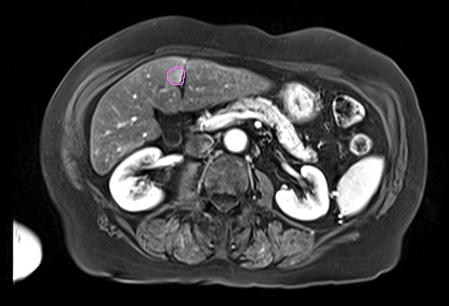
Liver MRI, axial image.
T1 fat-sat after contrast, arterial phase.
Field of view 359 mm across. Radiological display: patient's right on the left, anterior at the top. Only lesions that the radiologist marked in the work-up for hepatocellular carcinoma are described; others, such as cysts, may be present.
Description: This image shows a 14 mm segment 4 observation. It enhances more than the liver in the arterial phase.
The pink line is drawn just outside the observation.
IMPRESSION: With all sequences, the radiologist's category is LR-5, definitely HCC. Biopsy showed well differentiated hepatocellular carcinoma.